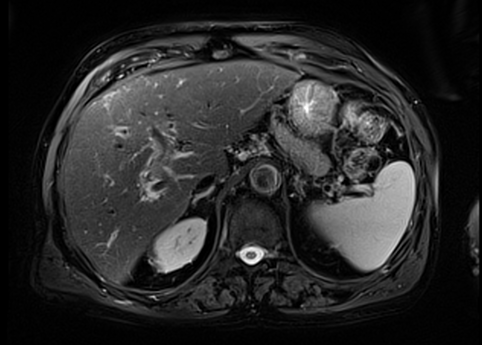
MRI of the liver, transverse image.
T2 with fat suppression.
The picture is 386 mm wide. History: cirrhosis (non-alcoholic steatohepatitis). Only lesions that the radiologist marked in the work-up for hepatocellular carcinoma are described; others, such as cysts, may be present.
This patient had no HCC.